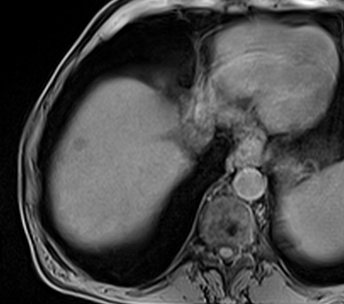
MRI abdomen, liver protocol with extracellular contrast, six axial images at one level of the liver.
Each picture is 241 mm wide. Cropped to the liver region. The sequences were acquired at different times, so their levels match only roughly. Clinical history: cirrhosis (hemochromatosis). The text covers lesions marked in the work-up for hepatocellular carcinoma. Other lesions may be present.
(1/6) Fat-suppressed T1 before contrast. A 12 mm segment 7 lesion is darker than the liver on pre-contrast T1.
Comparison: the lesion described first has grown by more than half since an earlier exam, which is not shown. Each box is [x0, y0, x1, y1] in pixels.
Position of the lesion: [74, 138, 86, 151].
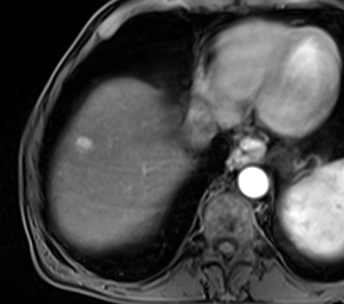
(2/6) Arterial phase T1 with fat suppression. The lesion shows arterial phase hyperenhancement. Position of the lesion: [76, 136, 91, 152].
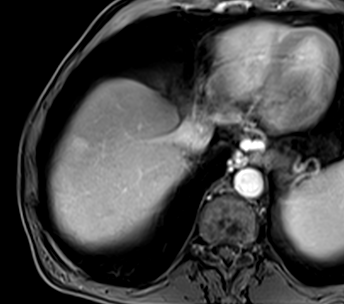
(3/6) T1 fat-sat after contrast, portal venous phase. The lesion remains hyperintense to the liver in the portal venous phase without washout and shows no capsule. Position of the lesion: [72, 137, 86, 149].
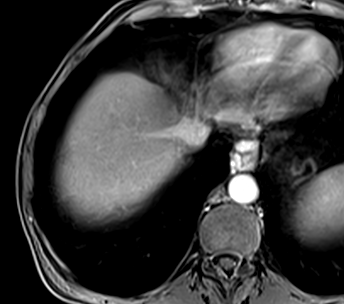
(4/6) Fat-suppressed T1, delayed phase. The lesion is not visible in the delayed phase.
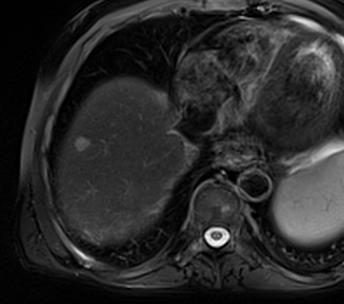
(5/6) T2 with fat suppression. The lesion has high signal on T2. The lesion lies within [75, 136, 89, 151].
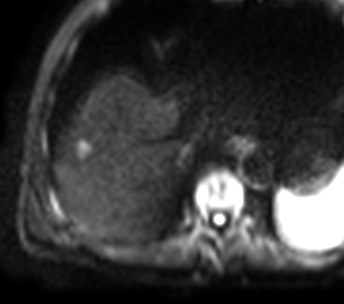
(6/6) DWI at high b-value (b = 800). The lesion is brighter than the liver on high b-value diffusion. The lesion lies within [77, 143, 91, 157].
Major features: arterial phase hyperenhancement and threshold growth. LR-4 (probably HCC). The major features alone would give LR-5; the radiologist chose one step lower. Recorded as a presumed dysplastic nodule; not diagnosed as HCC.